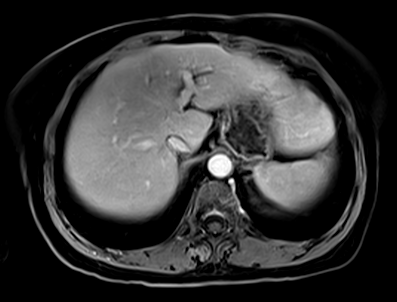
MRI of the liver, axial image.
T1 fat-sat after contrast, portal venous phase.
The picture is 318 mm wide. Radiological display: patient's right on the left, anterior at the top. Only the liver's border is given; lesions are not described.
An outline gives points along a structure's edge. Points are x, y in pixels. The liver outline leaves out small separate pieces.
The liver's border passes through (197, 44) (211, 44) (230, 56) (263, 62) (281, 71) (297, 86) (315, 95) (331, 114) (333, 128) (327, 139) (318, 148) (306, 153) (288, 153) (279, 146) (279, 132) (273, 108) (260, 95) (240, 94) (218, 104) (201, 105) (196, 103) (194, 90) (184, 86) (177, 102) (180, 114) (184, 115) (190, 111) (197, 111) (207, 115) (209, 122) (196, 147) (192, 148) (180, 134) (173, 132) (163, 138) (163, 145) (174, 154) (175, 158) (175, 187) (168, 202) (151, 214) (137, 218) (106, 215) (89, 208) (71, 187) (65, 171) (66, 137) (74, 115) (87, 91) (111, 65) (133, 53) (154, 47) (195, 46).